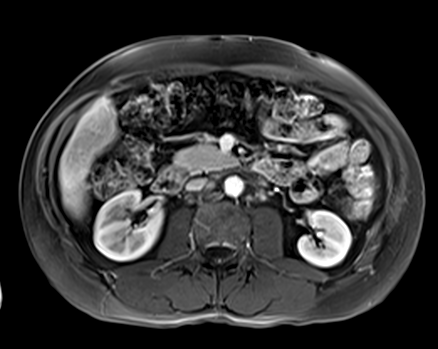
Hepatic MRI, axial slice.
T1 fat-sat after contrast, portal venous phase.
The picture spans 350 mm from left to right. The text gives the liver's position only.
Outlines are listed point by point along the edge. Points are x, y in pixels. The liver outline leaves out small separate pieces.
The liver's border passes through 101,102 107,102 110,106 111,124 115,128 115,131 110,139 95,151 93,158 90,161 84,175 84,212 81,217 76,217 67,210 64,189 60,181 60,170 62,168 62,161 65,157 65,153 77,130 77,126 82,119.